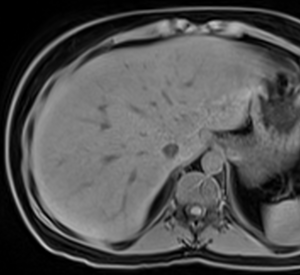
MRI of the liver with an extracellular gadolinium agent, one level of the liver on four sequences.
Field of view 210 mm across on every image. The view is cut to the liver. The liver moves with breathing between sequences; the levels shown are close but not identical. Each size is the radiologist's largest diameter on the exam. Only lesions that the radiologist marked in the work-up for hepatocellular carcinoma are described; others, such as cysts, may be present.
1. Unenhanced T1 fat-sat.
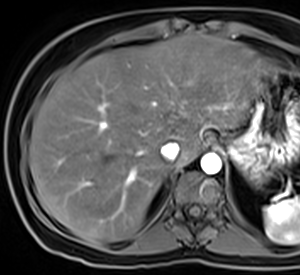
2. T1 fat-sat after contrast, arterial phase.
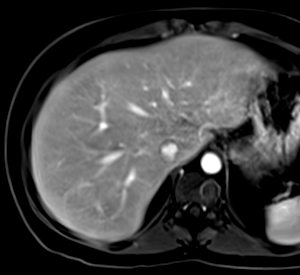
3. Fat-suppressed T1, portal venous phase.
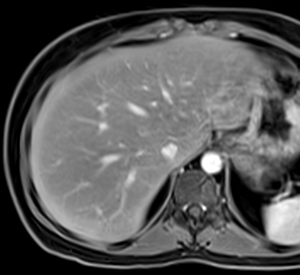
4. Fat-suppressed T1, delayed phase.
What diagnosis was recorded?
No HCC was found on this exam. Chronic liver disease without cirrhosis.